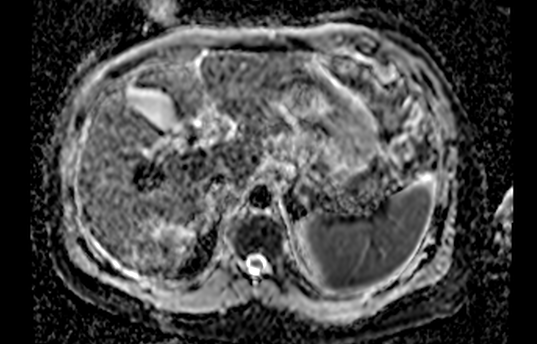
MRI abdomen, liver protocol, axial slice.
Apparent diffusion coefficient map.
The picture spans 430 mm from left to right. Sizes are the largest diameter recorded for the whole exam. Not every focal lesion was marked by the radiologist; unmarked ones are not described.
FINDINGS: This image shows a 34 mm segment 5 mass. It can be seen on the ADC map.
IMPRESSION: Reading of the full exam: LI-RADS category LR-5 (definitely HCC). Biopsy: well differentiated hepatocellular carcinoma.